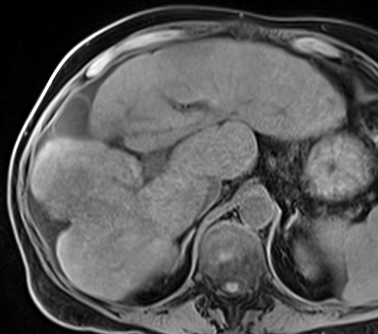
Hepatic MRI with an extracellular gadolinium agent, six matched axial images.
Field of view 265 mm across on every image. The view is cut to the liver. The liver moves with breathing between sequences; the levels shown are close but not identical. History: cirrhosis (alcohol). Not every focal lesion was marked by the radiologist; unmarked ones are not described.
Image 1: Fat-suppressed T1 before contrast.
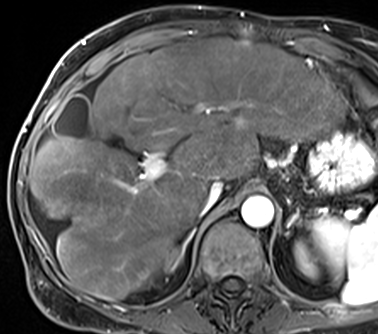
Image 2: T1 fat-sat after contrast, arterial phase.
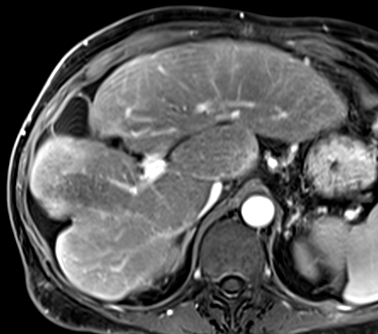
Image 3: Portal venous phase T1 with fat suppression.
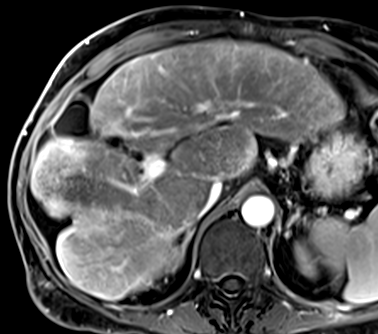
Image 4: T1 fat-sat after contrast, delayed phase.
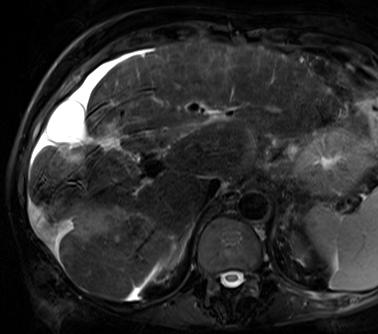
Image 5: T2 with fat suppression.
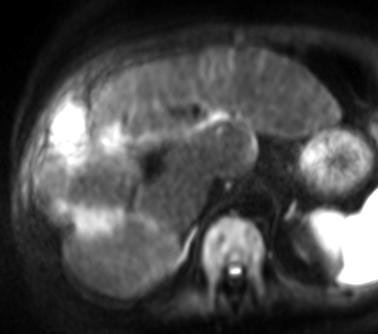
Image 6: Diffusion-weighted, high b-value (b = 600).
- Impression: No HCC was found on this exam.